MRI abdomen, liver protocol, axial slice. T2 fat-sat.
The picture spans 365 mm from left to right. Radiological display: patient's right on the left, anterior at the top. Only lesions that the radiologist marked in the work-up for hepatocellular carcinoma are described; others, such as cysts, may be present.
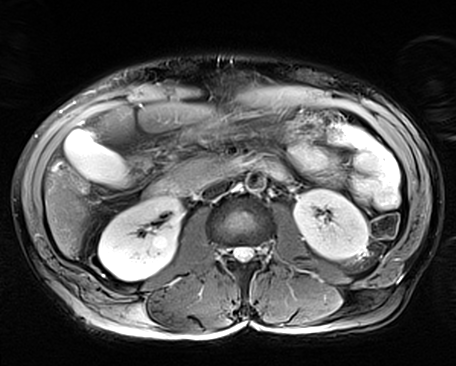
Conclusion: This patient had no HCC. Chronic liver disease without cirrhosis.
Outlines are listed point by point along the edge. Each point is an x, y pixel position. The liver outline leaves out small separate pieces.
Liver outline: 51,178 75,197 87,214 86,220 83,223 76,240 74,255 67,254 59,243 56,232 50,222 49,211 47,208 47,193 49,190 49,180. Another part of it: 157,104 209,107 212,109 212,112 201,120 193,123 182,124 174,129 147,130 139,122 138,113 145,107 155,106. A separate part of the liver in this plane: 122,109 131,110 130,135 123,140 103,140 100,137 99,127 97,124 107,116 110,116.